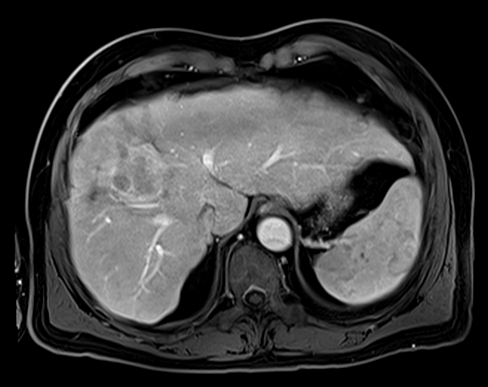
Hepatic MRI, axial image.
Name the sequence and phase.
Fat-suppressed T1, portal venous phase.
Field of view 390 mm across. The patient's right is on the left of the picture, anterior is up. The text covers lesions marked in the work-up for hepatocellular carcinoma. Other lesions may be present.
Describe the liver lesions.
Lesion of 70 mm in segment VIII. It washes out in the portal venous phase and has an enhancing capsule.
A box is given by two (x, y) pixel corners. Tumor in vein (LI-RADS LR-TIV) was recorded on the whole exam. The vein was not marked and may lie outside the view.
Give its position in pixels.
The lesion lies within (111, 142)-(165, 199).
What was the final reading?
Recorded as hepatocellular carcinoma.